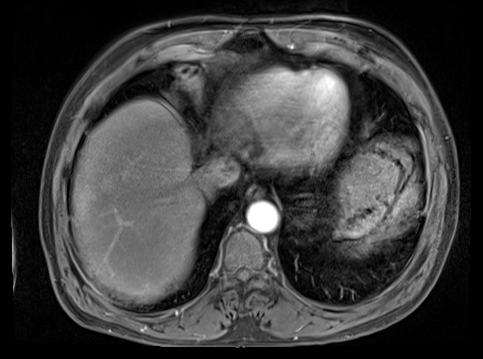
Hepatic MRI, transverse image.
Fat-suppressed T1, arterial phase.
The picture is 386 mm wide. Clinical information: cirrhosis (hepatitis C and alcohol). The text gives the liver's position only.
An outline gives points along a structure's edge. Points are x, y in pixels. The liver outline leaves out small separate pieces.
The outline of the liver runs through 139,104 153,104 161,106 175,119 182,131 188,149 189,165 185,185 200,200 201,207 194,224 192,250 180,275 158,293 136,297 125,295 107,287 88,267 79,241 76,220 76,191 82,160 91,139 119,112 125,108.